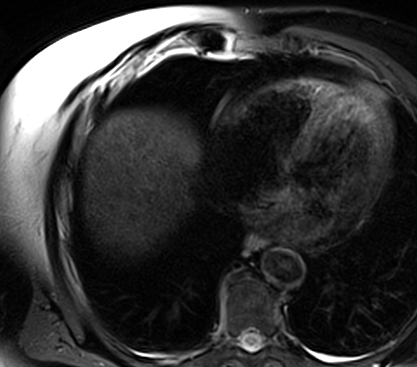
Liver MRI with an extracellular gadolinium agent, eight matched axial images.
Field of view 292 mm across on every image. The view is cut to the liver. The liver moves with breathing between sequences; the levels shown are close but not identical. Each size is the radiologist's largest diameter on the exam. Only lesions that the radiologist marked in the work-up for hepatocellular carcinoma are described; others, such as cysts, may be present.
(1/8) T2 with fat suppression. The 19 mm nodule in segment 8 is not visible on T2.
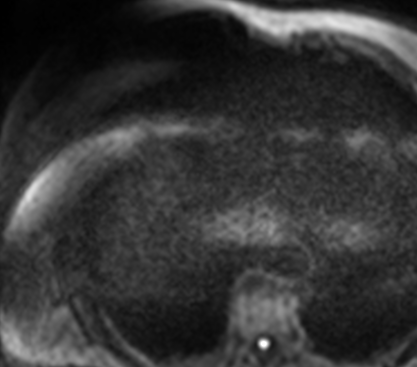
(2/8) Diffusion-weighted, high b-value (b = 800 s/mm²). The nodule has no correlate on high b-value diffusion.
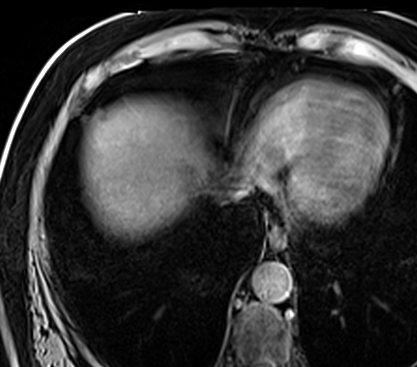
(3/8) Unenhanced T1 fat-sat. The nodule cannot be told from the liver on pre-contrast T1.
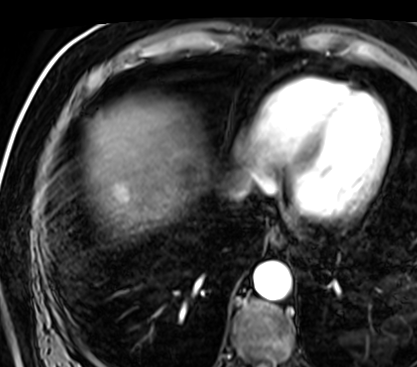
(4/8) Arterial phase, first of three in one breath-hold.
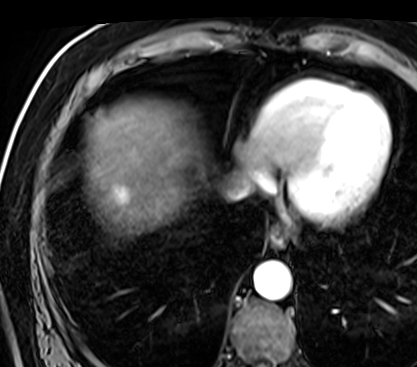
(5/8) Second of three arterial acquisitions.
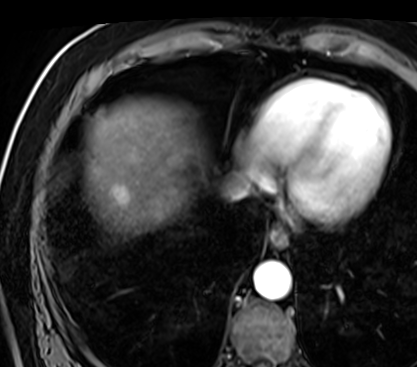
(6/8) Third of three arterial acquisitions. The nodule enhances more than the liver in the arterial phase.
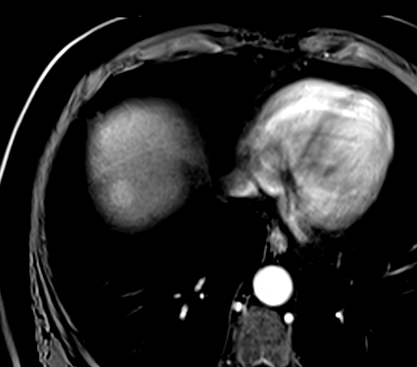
(7/8) Fat-suppressed T1, portal venous phase. The nodule is brighter than the liver in the portal venous phase and has no enhancing capsule.
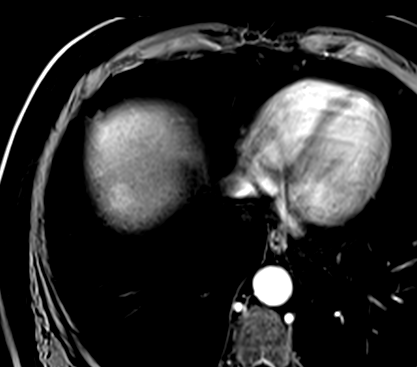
(8/8) Delayed phase T1 with fat suppression. The nodule is brighter than the liver in the delayed phase.
The radiologist also recorded washout, which is hard to see on these images. Major features: arterial phase hyperenhancement and washout. LR-4, probably HCC. The major features alone would give LR-5; the radiologist chose one step lower. Recorded as a presumed dysplastic nodule; not diagnosed as HCC.